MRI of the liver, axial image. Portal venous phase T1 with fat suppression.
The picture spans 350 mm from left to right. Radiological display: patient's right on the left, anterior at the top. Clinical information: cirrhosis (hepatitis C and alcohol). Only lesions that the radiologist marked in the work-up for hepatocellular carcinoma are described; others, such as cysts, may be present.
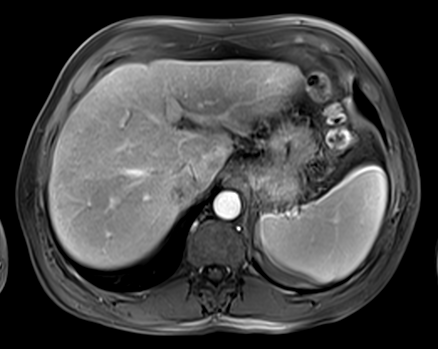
Description: This image shows a 32 mm observation in segment 7. It is darker than the liver in the portal venous phase (washout). The radiologist also recorded an enhancing capsule in the portal venous phase.
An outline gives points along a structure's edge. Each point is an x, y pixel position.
Outline of the observation: 178,176 190,178 190,180 197,187 197,193 194,200 190,204 174,205 166,197 166,190 169,184.
Impression: With all sequences, the radiologist's category is LI-RADS LR-5. Tissue diagnosis: moderately differentiated HCC.